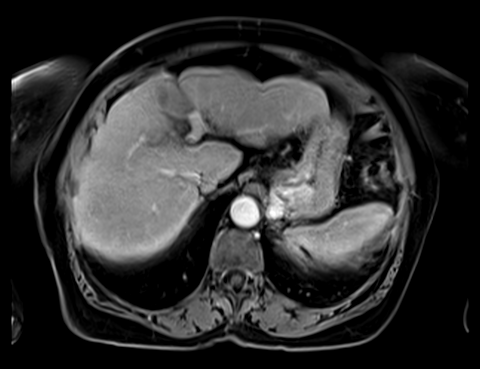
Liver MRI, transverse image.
Delayed phase T1 with fat suppression.
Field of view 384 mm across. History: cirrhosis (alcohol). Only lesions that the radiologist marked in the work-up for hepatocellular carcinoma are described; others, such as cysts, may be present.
No HCC was found on this exam.